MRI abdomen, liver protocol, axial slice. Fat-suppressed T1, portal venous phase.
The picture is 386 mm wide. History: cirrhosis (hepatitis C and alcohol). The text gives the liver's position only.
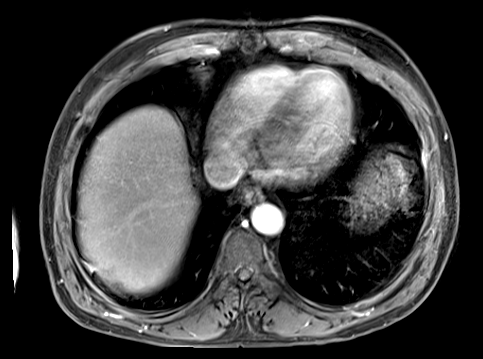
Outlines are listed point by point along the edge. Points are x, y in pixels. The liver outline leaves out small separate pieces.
The liver's border passes through (149, 108) (159, 110) (170, 117) (181, 132) (187, 159) (189, 183) (194, 195) (194, 211) (181, 258) (169, 277) (162, 285) (155, 289) (147, 292) (138, 292) (105, 276) (101, 269) (92, 260) (86, 249) (82, 234) (81, 215) (88, 165) (97, 144) (117, 123) (126, 117).